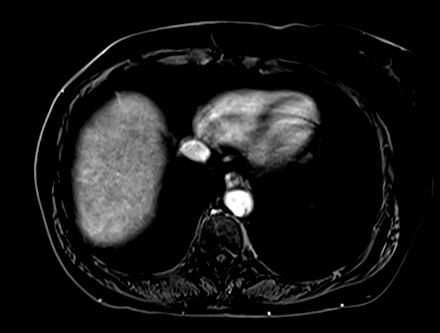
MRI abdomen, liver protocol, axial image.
Fat-suppressed T1, delayed phase.
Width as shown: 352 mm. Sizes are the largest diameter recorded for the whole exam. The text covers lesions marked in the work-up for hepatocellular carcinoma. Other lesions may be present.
A 14 mm observation in segment 7 is seen. It has nearly the same signal as the liver in the delayed phase and is bordered by an enhancing capsule. Washout in the delayed phase was recorded for this lesion and is subtle at most on this image.
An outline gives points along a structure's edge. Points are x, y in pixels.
The outline of the observation runs through 91,170 95,170 97,174 91,182 87,183 83,180 83,175.